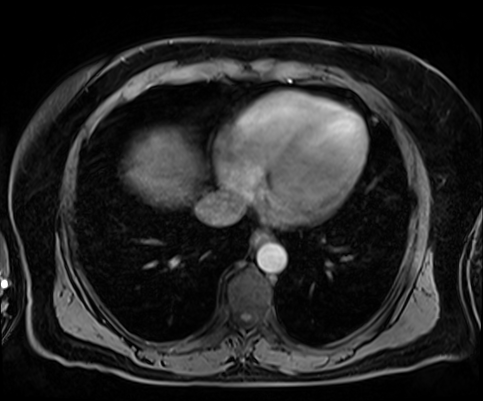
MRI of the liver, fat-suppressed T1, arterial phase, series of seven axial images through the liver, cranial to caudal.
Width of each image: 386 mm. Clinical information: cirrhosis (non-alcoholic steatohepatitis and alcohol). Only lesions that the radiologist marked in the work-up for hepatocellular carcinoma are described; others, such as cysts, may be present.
1.
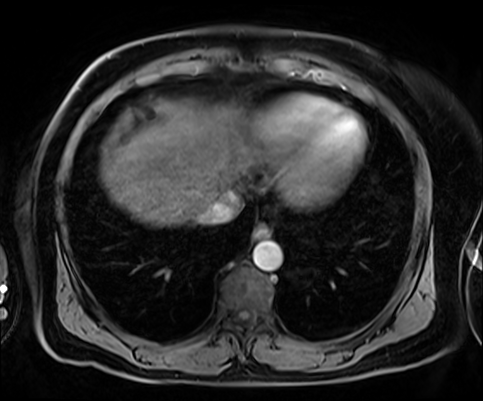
2.
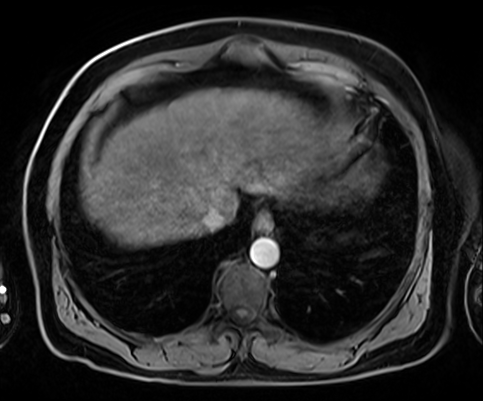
3.
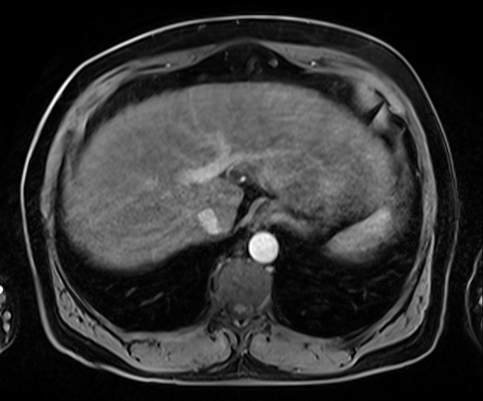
4.
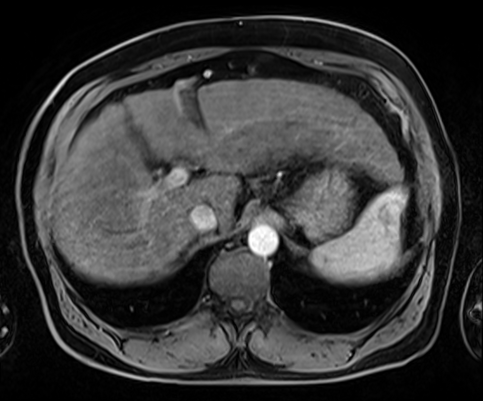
5.
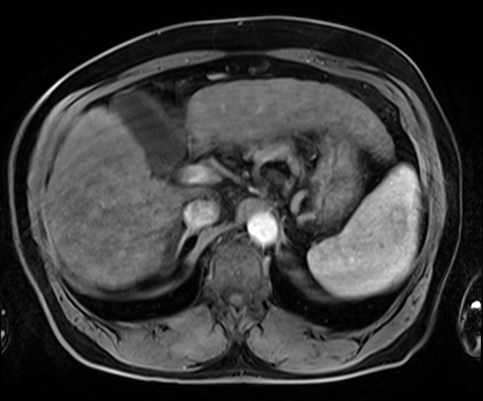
6.
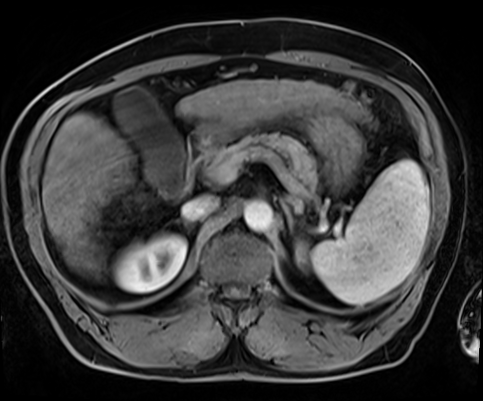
7.
No HCC was found on this exam.